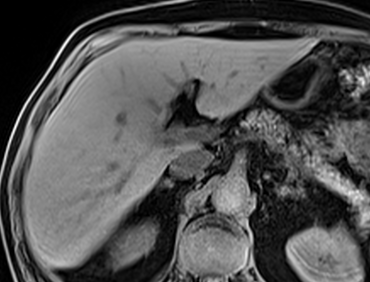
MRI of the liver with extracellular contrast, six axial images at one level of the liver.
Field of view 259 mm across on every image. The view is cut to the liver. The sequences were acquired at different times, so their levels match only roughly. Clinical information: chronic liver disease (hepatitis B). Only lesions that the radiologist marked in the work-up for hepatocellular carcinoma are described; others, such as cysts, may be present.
Image 1: Pre-contrast T1 with fat suppression.
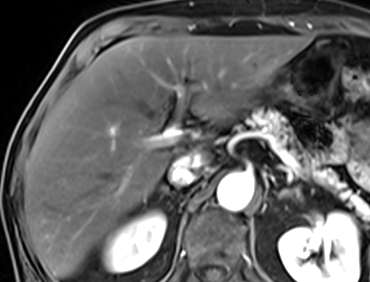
Image 2: T1 fat-sat after contrast, arterial phase.
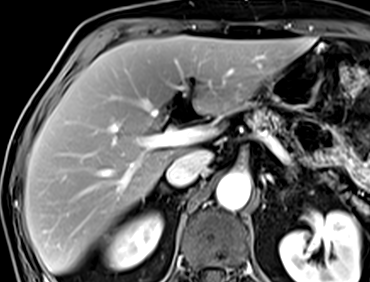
Image 3: Portal venous phase T1 with fat suppression.
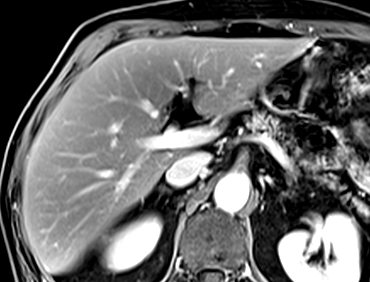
Image 4: Delayed phase T1 with fat suppression.
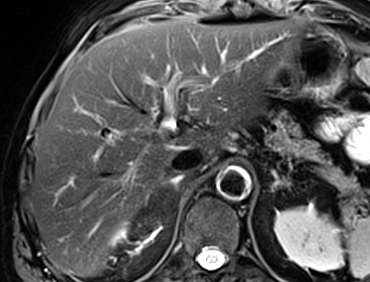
Image 5: T2 fat-sat.
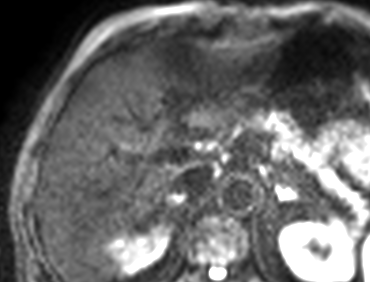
Image 6: DWI at high b-value (b = 800 s/mm²).
{"impression": "No HCC was found on this exam."}